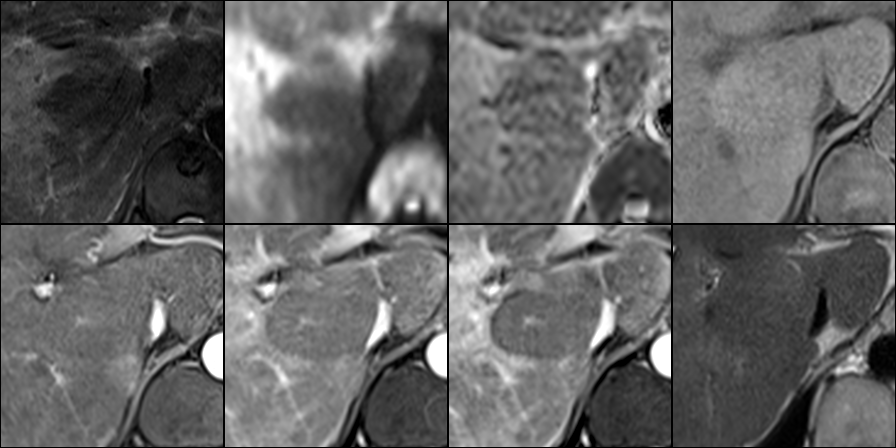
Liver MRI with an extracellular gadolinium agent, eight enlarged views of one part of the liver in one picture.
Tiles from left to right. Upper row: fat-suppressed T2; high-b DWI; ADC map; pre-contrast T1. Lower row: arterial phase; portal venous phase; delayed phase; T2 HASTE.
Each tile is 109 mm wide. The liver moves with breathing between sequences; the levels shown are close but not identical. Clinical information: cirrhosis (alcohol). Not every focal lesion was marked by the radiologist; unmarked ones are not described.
No HCC was found on this exam.